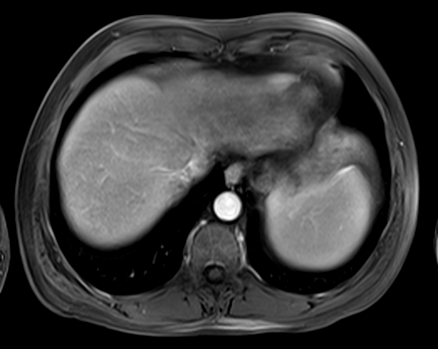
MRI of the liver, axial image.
Portal venous phase T1 with fat suppression.
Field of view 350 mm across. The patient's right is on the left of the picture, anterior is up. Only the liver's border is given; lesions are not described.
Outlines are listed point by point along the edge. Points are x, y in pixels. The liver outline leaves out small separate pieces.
The outline of the liver runs through 185,64 200,64 197,69 198,70 247,77 271,89 288,106 296,111 299,116 301,116 308,128 308,139 301,145 297,145 295,147 274,148 257,155 242,152 235,148 223,147 212,156 209,165 192,187 190,187 183,195 173,200 167,207 161,209 144,231 119,244 101,244 99,242 91,241 76,231 70,223 65,210 64,187 62,185 62,177 60,175 60,150 65,137 74,124 77,114 102,89 108,87 114,82 128,77 133,77 143,70 153,69 158,65.